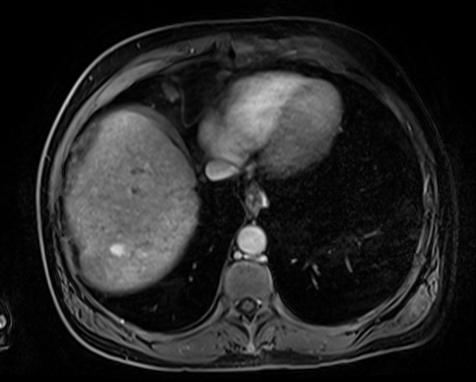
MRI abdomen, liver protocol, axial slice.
Arterial phase T1 with fat suppression.
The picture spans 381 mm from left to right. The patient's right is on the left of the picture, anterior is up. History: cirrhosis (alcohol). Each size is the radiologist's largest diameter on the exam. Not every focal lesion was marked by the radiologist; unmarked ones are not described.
Findings: Observation of 13 mm in segment VII. It enhances more than the liver in the arterial phase.